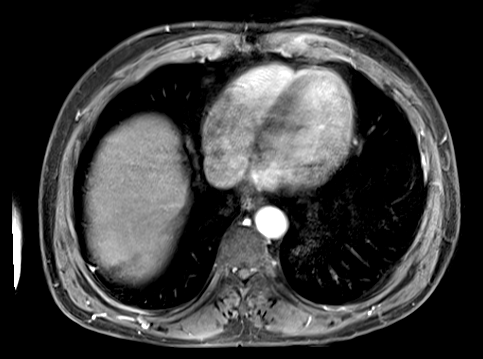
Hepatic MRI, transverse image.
Fat-suppressed T1, portal venous phase.
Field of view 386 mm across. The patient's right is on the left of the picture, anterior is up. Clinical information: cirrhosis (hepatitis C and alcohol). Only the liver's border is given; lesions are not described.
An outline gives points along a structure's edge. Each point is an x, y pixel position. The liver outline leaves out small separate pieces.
Liver outline: (146, 115) (158, 117) (167, 122) (179, 139) (184, 151) (189, 172) (188, 187) (191, 191) (191, 204) (173, 248) (162, 266) (149, 279) (133, 283) (109, 279) (98, 268) (90, 252) (85, 236) (85, 202) (89, 179) (102, 139) (118, 126) (140, 116).